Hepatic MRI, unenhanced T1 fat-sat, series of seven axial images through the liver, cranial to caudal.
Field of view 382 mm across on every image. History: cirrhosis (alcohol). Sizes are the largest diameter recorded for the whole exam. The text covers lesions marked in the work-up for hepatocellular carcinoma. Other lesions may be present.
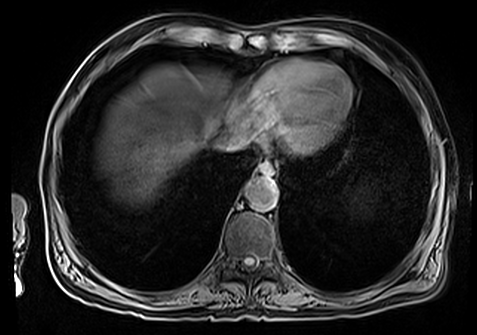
Image 1 of 7
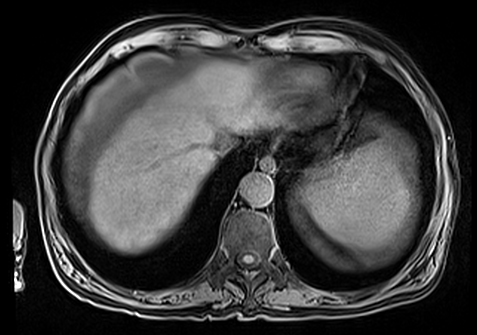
Image 2 of 7
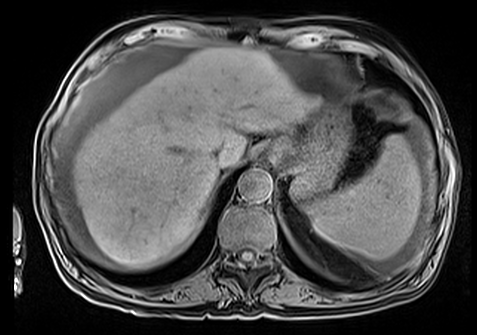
Image 3 of 7
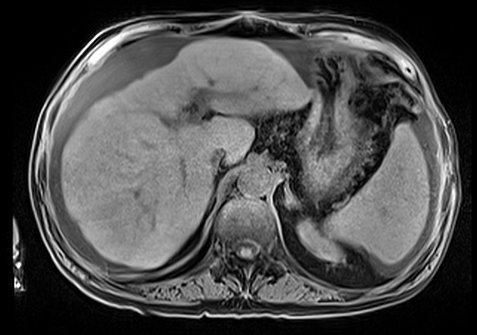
Image 4 of 7
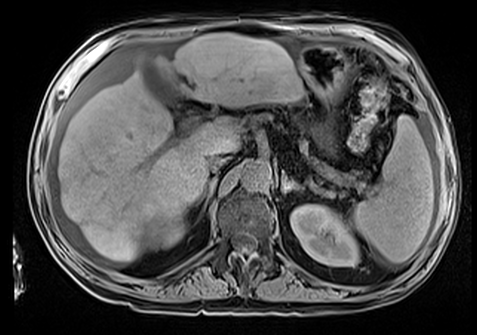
Image 5 of 7
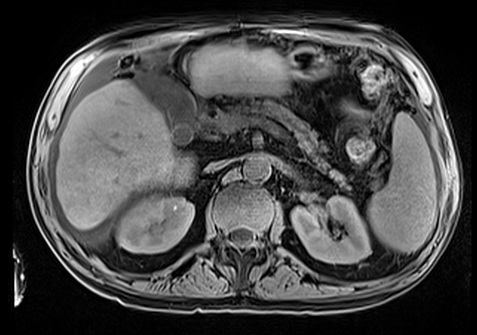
Image 6 of 7
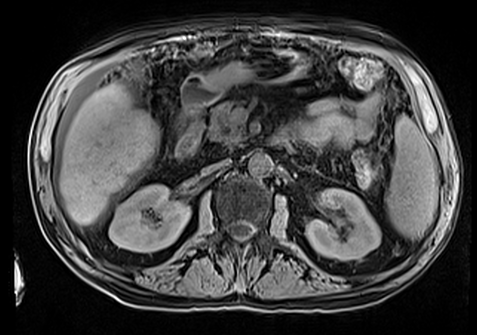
Image 7 of 7
- Impression: No HCC was found on this exam.